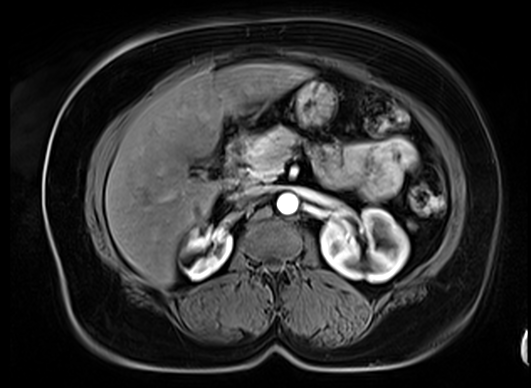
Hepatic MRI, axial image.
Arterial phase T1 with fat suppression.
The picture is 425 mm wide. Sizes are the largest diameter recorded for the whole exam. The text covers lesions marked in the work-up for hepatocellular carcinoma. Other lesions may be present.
Findings: Lesion of 3.0 cm in segment 7. It shows arterial phase hyperenhancement. It is cut away from its widest part here.
Impression: Reading of the full exam: LI-RADS category LR-5 (definitely HCC). Tissue diagnosis: well differentiated HCC.